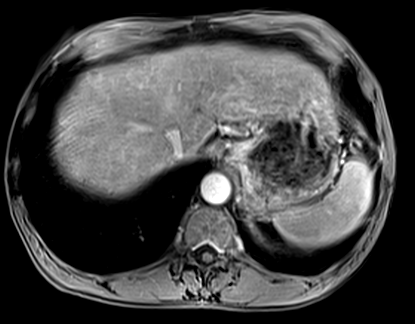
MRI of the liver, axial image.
Portal venous phase T1 with fat suppression.
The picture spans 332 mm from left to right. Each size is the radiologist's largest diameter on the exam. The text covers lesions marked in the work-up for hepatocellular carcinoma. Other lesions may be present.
FINDINGS: This image shows a 17 mm segment 8 observation. It is partly darker than the liver in the portal venous phase (subtle washout). This slice passes off its center. An enhancing capsule in the portal venous phase was recorded for this lesion.
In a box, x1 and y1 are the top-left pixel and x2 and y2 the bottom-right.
Position of the observation: x1=87 y1=71 x2=100 y2=82.
Summary: On the whole exam it was read as LI-RADS category LR-5 (definitely HCC). Diagnosed as hepatocellular carcinoma on imaging.